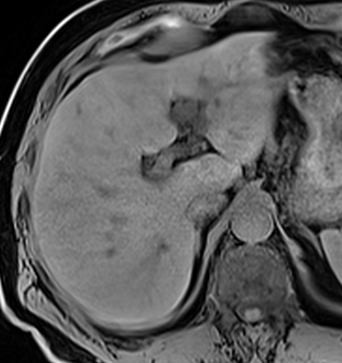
MRI of the liver with extracellular contrast, four matched axial images.
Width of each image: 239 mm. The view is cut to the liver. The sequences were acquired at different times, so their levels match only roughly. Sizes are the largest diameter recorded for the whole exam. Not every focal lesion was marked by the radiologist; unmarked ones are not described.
Image 1 of 4: Fat-suppressed T1 before contrast.
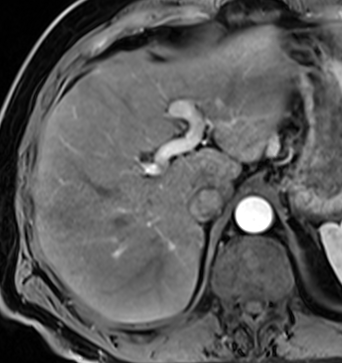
Image 2 of 4: Arterial phase T1 with fat suppression.
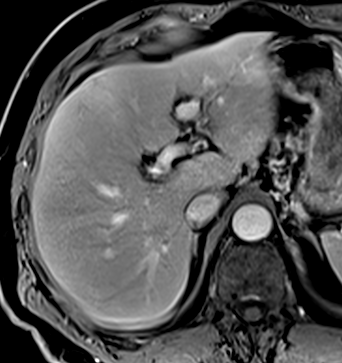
Image 3 of 4: Portal venous phase T1 with fat suppression.
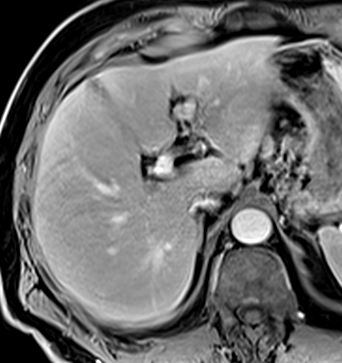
Image 4 of 4: T1 fat-sat after contrast, delayed phase.
{"impression": "No HCC was found on this exam. No cirrhosis was recorded."}